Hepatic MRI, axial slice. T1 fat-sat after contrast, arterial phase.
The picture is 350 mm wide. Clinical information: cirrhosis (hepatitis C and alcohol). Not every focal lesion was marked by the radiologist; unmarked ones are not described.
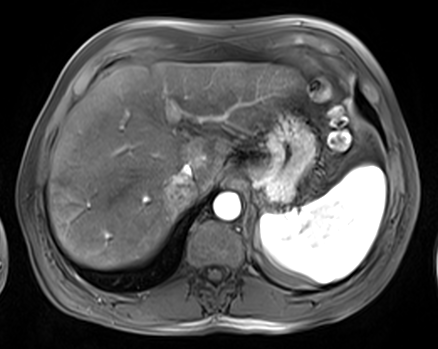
A lesion of 3.2 cm in segment 7 is seen. It is hyperenhancing in the arterial phase.
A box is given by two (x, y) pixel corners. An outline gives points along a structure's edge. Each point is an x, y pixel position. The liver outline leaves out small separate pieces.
Position of the lesion: (163, 173)-(197, 210).
Liver outline: (153, 64) (286, 67) (296, 71) (296, 86) (284, 103) (267, 120) (263, 121) (227, 151) (222, 158) (220, 169) (217, 172) (214, 181) (172, 222) (172, 225) (165, 234) (162, 242) (153, 251) (124, 266) (103, 266) (101, 264) (81, 261) (64, 246) (57, 230) (57, 214) (52, 200) (52, 168) (55, 158) (62, 145) (69, 122) (75, 110) (94, 89) (118, 70) (126, 67) (135, 67) (137, 65) (143, 67) (150, 73) (153, 69).